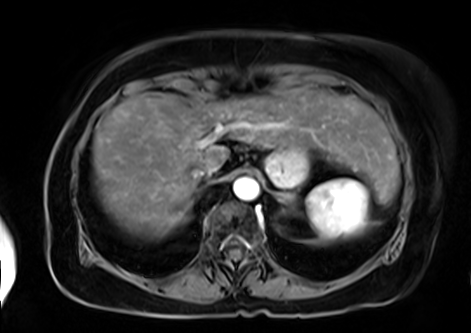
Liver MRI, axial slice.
Arterial phase T1 with fat suppression.
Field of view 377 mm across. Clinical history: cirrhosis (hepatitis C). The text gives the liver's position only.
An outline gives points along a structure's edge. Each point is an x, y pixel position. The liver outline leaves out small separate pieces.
The liver's border passes through (300, 89) (310, 89) (335, 95) (354, 96) (374, 108) (388, 128) (397, 165) (397, 185) (391, 196) (384, 203) (378, 203) (371, 184) (362, 174) (347, 165) (329, 159) (328, 155) (320, 148) (269, 146) (257, 142) (228, 137) (218, 138) (203, 151) (202, 159) (206, 163) (208, 169) (203, 169) (199, 165) (193, 165) (190, 167) (190, 178) (198, 181) (181, 210) (180, 215) (165, 232) (154, 236) (148, 236) (138, 232) (117, 220) (104, 203) (100, 182) (95, 170) (95, 133) (102, 122) (125, 103) (144, 96) (171, 95) (189, 102) (230, 104) (245, 102) (252, 98) (269, 97).